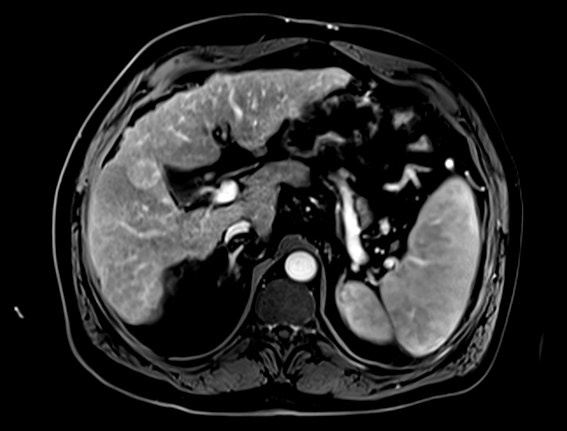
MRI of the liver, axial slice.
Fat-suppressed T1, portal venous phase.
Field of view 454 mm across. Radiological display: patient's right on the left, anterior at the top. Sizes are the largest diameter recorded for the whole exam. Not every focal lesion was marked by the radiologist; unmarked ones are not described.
Findings: A lesion of 4.8 cm in segment V is seen. It is brighter than the liver in the portal venous phase. This slice passes off its center. An enhancing capsule in the portal venous phase was recorded for this lesion. Washout in the portal venous phase was recorded for this lesion but is not obvious on this image.
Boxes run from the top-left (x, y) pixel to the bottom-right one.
The lesion lies within (128, 159) to (159, 188).
IMPRESSION: On the whole exam it was read as LI-RADS LR-5. Tissue diagnosis: well differentiated HCC.